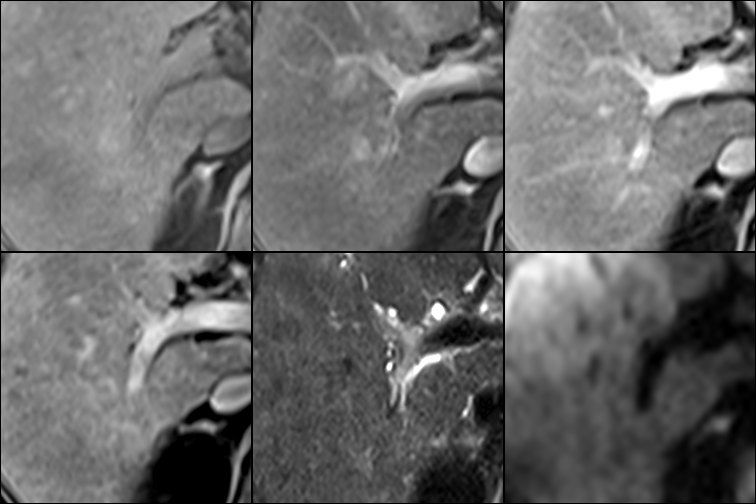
MRI of the liver with an extracellular gadolinium agent, a panel of six enlarged axial views of the same region.
Tiles from left to right. Upper row: pre-contrast T1; arterial phase; portal venous phase. Lower row: delayed phase; fat-suppressed T2; high-b DWI.
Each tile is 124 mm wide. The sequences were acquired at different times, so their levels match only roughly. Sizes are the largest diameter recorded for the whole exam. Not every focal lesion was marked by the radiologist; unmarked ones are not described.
Reading: A 1.7 cm observation in segment VI is seen. It is brighter than the liver on pre-contrast T1. It shows arterial phase hyperenhancement. It has nearly the same signal as the liver in the portal venous phase. It has nearly the same signal as the liver in the delayed phase and is bordered by an enhancing capsule. It is not visible on T2 or on high b-value diffusion. Washout was recorded for this lesion and is subtle at most on these views.
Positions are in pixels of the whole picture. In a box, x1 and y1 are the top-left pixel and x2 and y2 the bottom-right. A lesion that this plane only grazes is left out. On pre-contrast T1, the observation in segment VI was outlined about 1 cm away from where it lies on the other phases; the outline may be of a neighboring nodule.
Position of the observation on the arterial phase tile: x1=353 y1=137 x2=370 y2=160. On the portal venous phase tile, the observation lies within x1=602 y1=139 x2=620 y2=158.
IMPRESSION: 1.7 cm segment VI observation. Major features: arterial phase hyperenhancement, washout and an enhancing capsule. LR-5 (definitely HCC). HCC by imaging criteria.